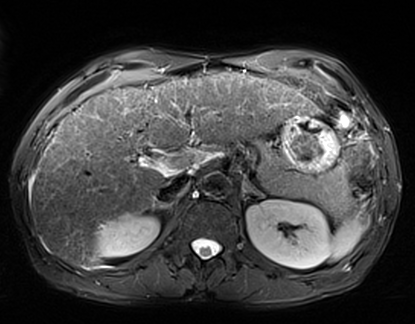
MRI of the liver, axial image.
T2 with fat suppression.
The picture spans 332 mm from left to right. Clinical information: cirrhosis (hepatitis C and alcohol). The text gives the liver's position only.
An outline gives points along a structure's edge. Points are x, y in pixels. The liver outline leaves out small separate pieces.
Liver outline: 210,76 251,77 278,83 314,103 320,111 318,113 292,114 259,133 218,142 207,139 197,130 193,119 193,104 184,113 189,132 185,142 179,145 148,146 139,153 136,159 138,170 155,172 161,176 160,183 146,206 137,212 114,213 105,218 93,231 90,240 90,259 86,261 76,261 63,257 53,250 44,236 36,212 36,190 44,161 51,151 51,146 57,134 68,120 88,102 117,89 149,88 177,80 199,79.